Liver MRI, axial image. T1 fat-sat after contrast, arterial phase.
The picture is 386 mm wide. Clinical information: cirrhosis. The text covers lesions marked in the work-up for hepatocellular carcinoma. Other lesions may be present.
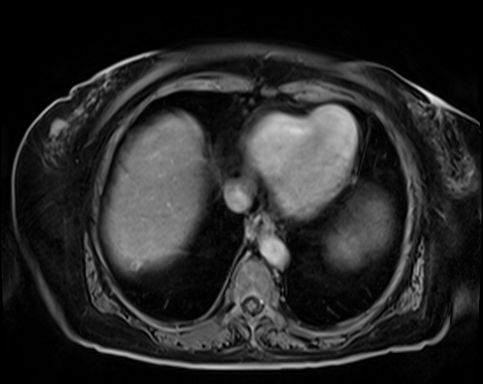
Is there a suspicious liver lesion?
This image shows a 1.2 cm segment VII lesion. It is darker than the liver in the arterial phase. This slice passes off its center. Arterial phase hyperenhancement was recorded for this lesion but is not obvious on this image.
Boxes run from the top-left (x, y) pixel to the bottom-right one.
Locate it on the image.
Position of the lesion: (131, 261) to (139, 269).
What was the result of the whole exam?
Reading of the full exam: LI-RADS LR-4. The radiologist's working diagnosis was a dysplastic nodule.